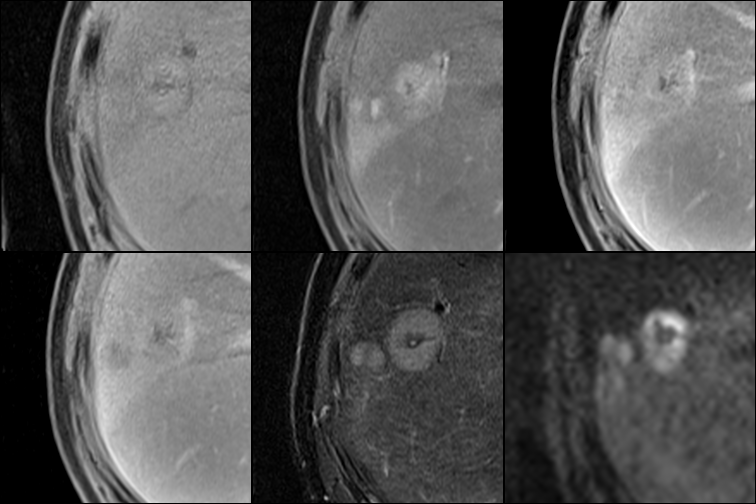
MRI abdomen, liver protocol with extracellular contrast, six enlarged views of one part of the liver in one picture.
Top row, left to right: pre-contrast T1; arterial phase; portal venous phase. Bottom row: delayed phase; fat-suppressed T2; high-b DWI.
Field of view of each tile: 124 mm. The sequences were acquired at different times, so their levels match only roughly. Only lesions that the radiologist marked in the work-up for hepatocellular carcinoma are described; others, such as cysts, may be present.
Reading: A 37 mm lesion in segment 8 is seen. It is about isointense to the liver on pre-contrast T1. It enhances more than the liver in the arterial phase. It is about isointense to the liver in the portal venous phase. It shows subtle washout in the delayed phase and has an enhancing capsule. It is brighter than the liver on T2.
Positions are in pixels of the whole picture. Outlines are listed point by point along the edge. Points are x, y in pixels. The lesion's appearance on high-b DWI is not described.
Outline of the 37 mm lesion in segment 8 on the portal venous phase tile: 665,52 677,52 693,66 693,104 691,111 678,122 670,120 649,106 640,85 640,78 644,71.
Conclusion: 37 mm lesion in segment 8. Major features: arterial phase hyperenhancement, washout and an enhancing capsule. LR-5 (definitely HCC). Tissue diagnosis: moderately differentiated HCC. Also in view: a 21 mm segment 8 lesion (LR-5, HCC by imaging).